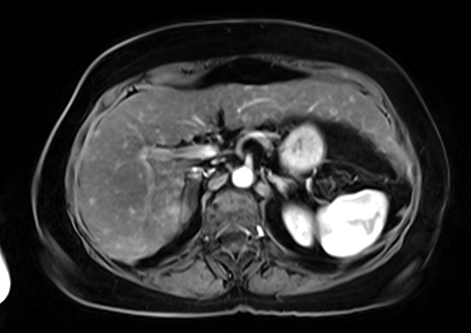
MRI of the liver, axial slice.
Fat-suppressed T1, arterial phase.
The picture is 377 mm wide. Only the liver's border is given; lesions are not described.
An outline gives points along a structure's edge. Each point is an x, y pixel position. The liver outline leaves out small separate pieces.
The outline of the liver runs through 304,81 319,81 337,85 362,95 385,125 387,132 402,155 403,162 399,165 384,146 345,121 328,119 314,114 282,114 258,125 235,127 227,123 227,106 218,102 213,110 213,127 210,129 192,133 188,137 181,134 174,141 154,141 147,146 146,155 152,162 184,161 186,163 184,176 188,186 187,197 184,203 169,217 162,243 148,254 128,259 103,249 90,233 80,207 83,166 98,130 123,102 148,92 166,91 190,95 218,88 270,88.